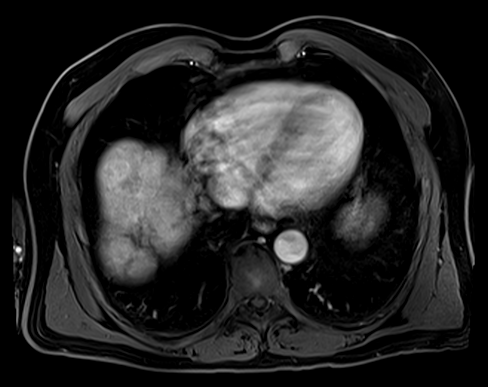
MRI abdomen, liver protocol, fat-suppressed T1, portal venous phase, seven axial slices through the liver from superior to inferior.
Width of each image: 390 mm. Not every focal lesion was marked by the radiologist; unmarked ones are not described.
(1/7) A lesion of 70 mm in segment 8 is brighter than the liver in the portal venous phase.
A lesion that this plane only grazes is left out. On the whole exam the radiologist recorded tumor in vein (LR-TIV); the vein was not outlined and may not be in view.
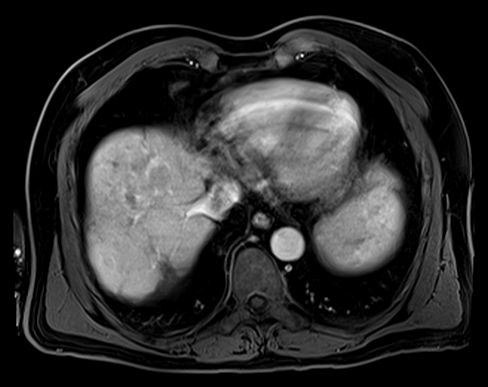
(2/7) The lesion is seen again.
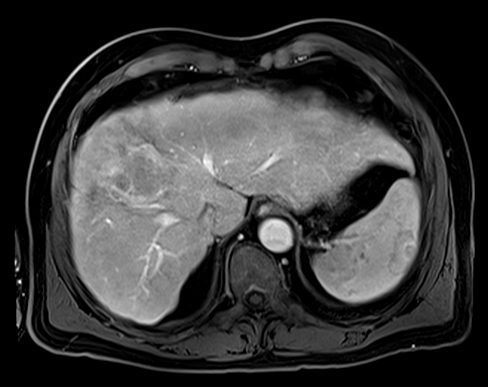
(3/7) The lesion is seen again.
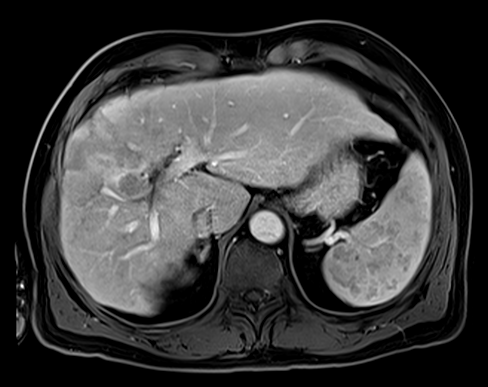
(4/7)
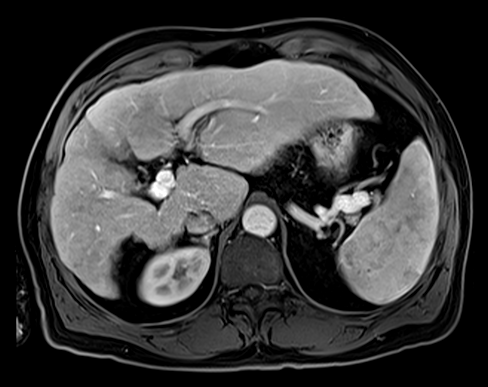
(5/7)
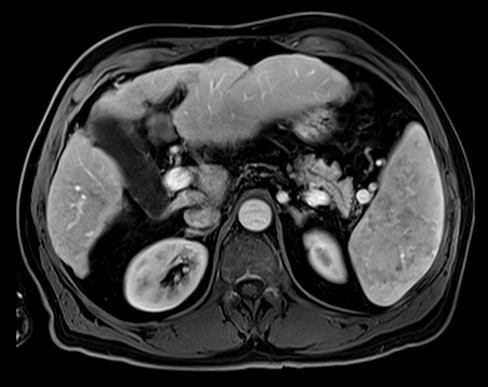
(6/7)
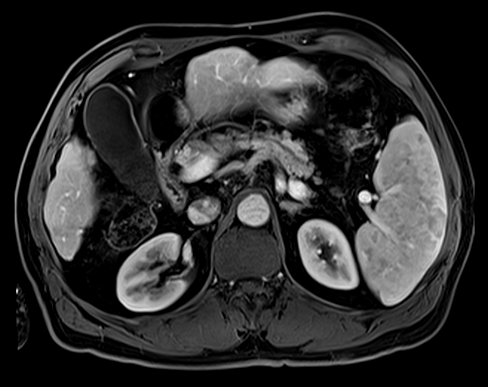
(7/7)
Marked on the whole exam (one): 70 mm segment 8 lesion, recorded as HCC. Infiltrative tumor, beyond early stage by the Barcelona criteria. Background: cirrhosis. Background liver as recorded for the exam: moderate cirrhotic distortion.